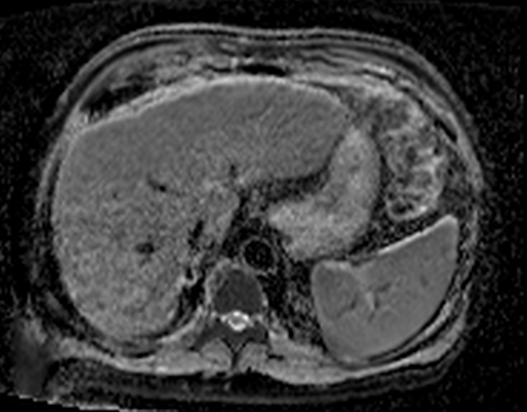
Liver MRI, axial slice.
ADC map.
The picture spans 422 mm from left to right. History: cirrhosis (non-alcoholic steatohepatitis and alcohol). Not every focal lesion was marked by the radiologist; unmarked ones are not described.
- Impression: This patient had no HCC.